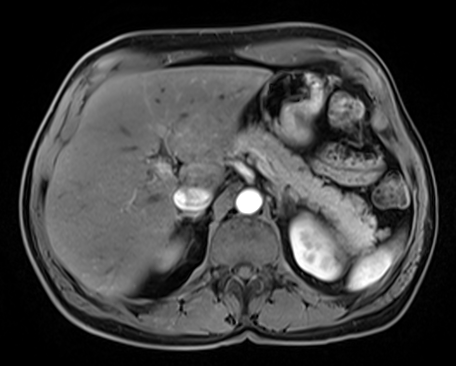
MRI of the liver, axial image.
T1 fat-sat after contrast, arterial phase.
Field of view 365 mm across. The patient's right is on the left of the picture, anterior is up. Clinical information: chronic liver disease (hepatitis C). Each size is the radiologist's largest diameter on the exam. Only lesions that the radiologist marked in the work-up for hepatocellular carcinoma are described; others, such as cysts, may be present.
No hepatocellular carcinoma was diagnosed in this patient.
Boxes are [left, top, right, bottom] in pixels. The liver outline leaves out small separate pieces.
Bounding box of the liver: [48, 68, 269, 292].